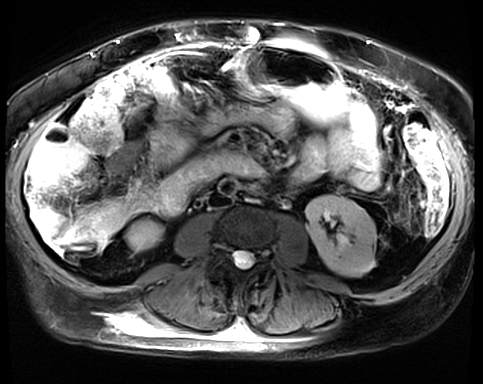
MRI abdomen, liver protocol, transverse image.
Fat-suppressed T2.
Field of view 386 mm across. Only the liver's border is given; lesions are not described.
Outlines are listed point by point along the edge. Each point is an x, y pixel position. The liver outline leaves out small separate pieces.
Liver outline: (129, 143) (141, 143) (140, 150) (129, 161) (128, 166) (125, 169) (120, 172) (110, 170) (107, 166) (108, 161).